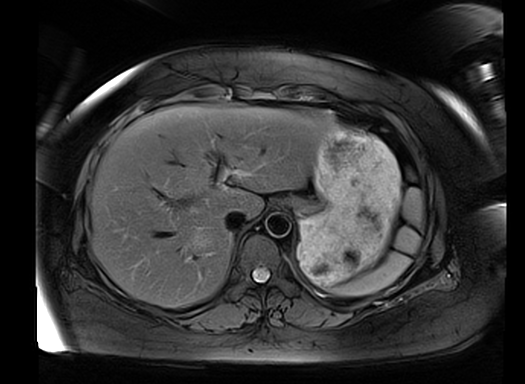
MRI of the liver, axial image.
Fat-suppressed T2.
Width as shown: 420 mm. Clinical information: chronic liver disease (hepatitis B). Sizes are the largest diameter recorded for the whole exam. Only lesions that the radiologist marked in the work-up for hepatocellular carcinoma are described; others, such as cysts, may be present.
There is a 2.1 cm nodule in segment 7. It is slightly brighter than the liver on T2. It is cut away from its widest part here.
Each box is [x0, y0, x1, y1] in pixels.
The nodule lies within [193, 233, 205, 248]. Reading of the full exam: LR-5 (definitely HCC). Biopsy: well differentiated hepatocellular carcinoma.